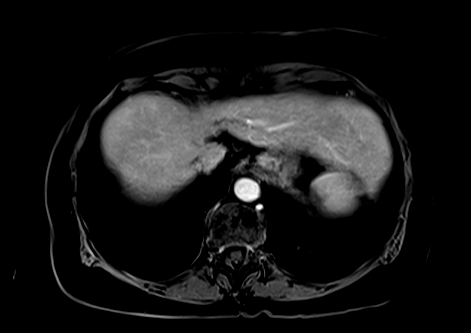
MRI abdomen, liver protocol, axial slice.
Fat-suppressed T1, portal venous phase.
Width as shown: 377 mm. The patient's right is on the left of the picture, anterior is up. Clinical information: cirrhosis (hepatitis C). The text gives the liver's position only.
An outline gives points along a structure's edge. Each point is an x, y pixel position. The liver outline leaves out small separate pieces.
The liver's border passes through 287,95 310,95 346,100 355,103 377,117 386,136 390,159 380,193 374,202 369,197 362,180 352,171 330,165 304,151 267,147 242,138 227,128 212,129 200,137 200,140 206,146 189,161 193,165 194,175 178,190 163,199 144,199 130,193 124,187 117,171 106,160 103,152 102,126 105,117 114,109 141,97 157,97 185,106 195,112 206,112 218,102 225,100 240,97.